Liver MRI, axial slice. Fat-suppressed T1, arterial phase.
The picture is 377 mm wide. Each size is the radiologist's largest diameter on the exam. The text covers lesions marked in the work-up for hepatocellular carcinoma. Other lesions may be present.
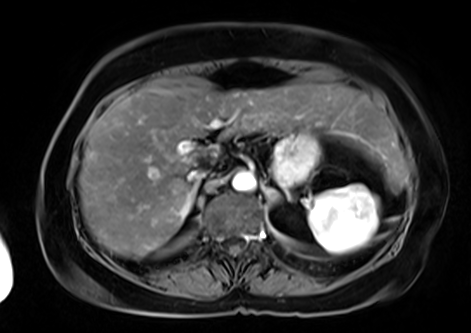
{"findings": "An observation of 16 mm in segment 8 is seen. It is hyperenhancing in the arterial phase.",
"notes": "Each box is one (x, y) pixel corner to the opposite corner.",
"position": "Position of the observation: (148, 166) to (160, 180)."}